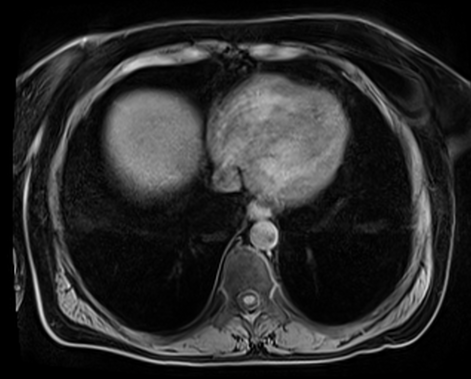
MRI of the liver, pre-contrast T1 with fat suppression, seven axial slices through the liver from superior to inferior.
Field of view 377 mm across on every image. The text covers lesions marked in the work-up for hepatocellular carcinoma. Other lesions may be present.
Image 1 of 7
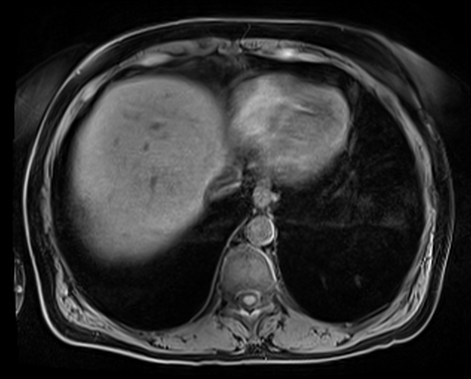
Image 2 of 7
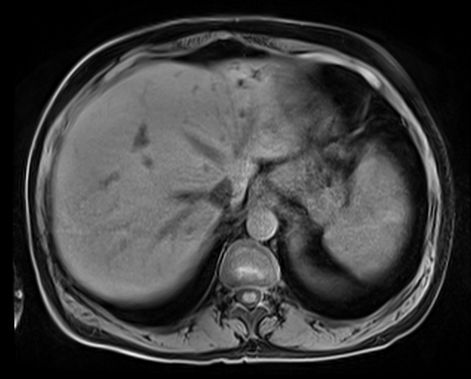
Image 3 of 7
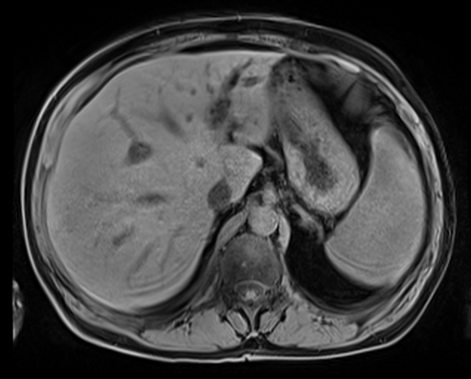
Image 4 of 7
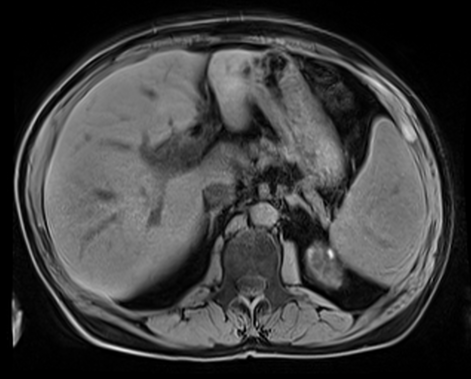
Image 5 of 7
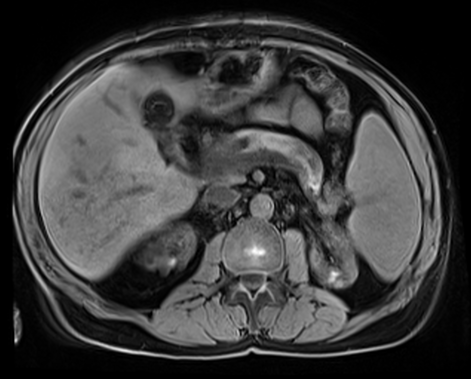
Image 6 of 7
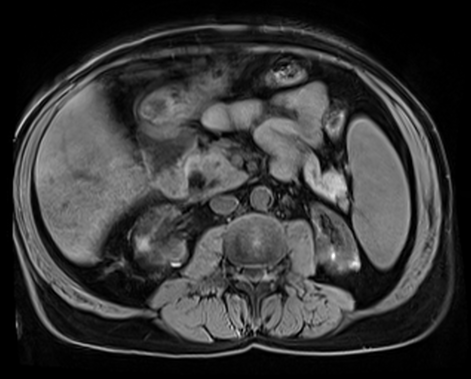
Image 7 of 7
Summary: No HCC was found on this exam. Chronic liver disease without cirrhosis.